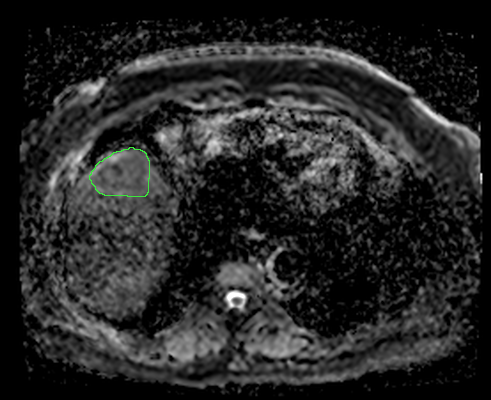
MRI abdomen, liver protocol, axial slice.
ADC map.
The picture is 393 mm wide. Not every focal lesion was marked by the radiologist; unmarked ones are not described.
There is a 57 mm segment 8 observation. It can be seen on the ADC map.
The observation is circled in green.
With all sequences, the radiologist's category is LI-RADS LR-5. Diagnosed as hepatocellular carcinoma on imaging.